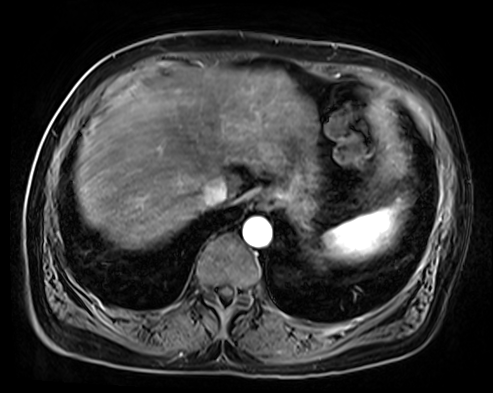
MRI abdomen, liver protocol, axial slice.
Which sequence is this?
Fat-suppressed T1, arterial phase.
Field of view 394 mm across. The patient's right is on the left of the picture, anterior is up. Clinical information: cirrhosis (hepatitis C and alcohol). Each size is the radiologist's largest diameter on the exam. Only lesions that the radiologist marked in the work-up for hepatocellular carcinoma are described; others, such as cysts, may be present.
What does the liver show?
There is a 9 mm segment 4 observation. It is hyperenhancing in the arterial phase. It is cut away from its widest part here.
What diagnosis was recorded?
On the whole exam it was read as LI-RADS LR-4. Recorded as a presumed dysplastic nodule; not diagnosed as HCC.